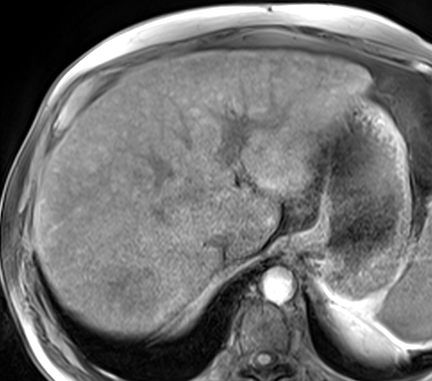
MRI abdomen, liver protocol with an extracellular gadolinium agent, six axial images at one level of the liver.
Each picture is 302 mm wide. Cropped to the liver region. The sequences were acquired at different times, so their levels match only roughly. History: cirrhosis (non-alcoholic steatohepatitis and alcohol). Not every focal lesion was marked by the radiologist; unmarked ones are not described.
1. Fat-suppressed T1 before contrast. A lesion of 17 mm in segment 8 is about isointense to the liver on pre-contrast T1.
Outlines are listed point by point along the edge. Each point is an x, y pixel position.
Outline of the lesion: 116,176 121,176 127,181 127,189 123,191 113,189 112,180.
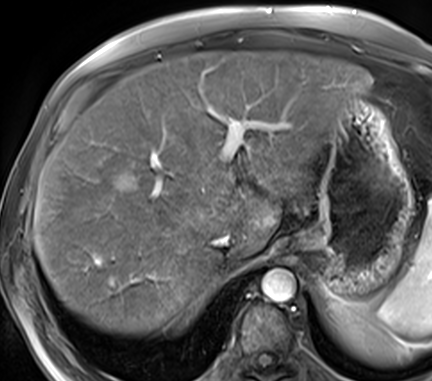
2. T1 fat-sat after contrast, arterial phase. The lesion is hyperenhancing in the arterial phase. The outline of the lesion runs through 125,174 135,178 135,187 133,189 118,189 115,187 115,182.
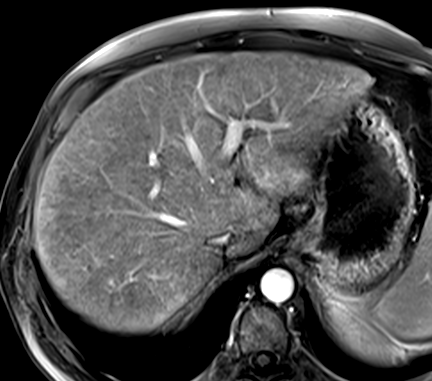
3. Fat-suppressed T1, portal venous phase. The lesion cannot be told from the liver in the portal venous phase.
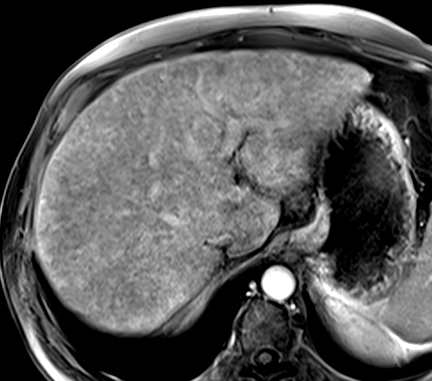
4. Fat-suppressed T1, delayed phase. The lesion cannot be told from the liver in the delayed phase.
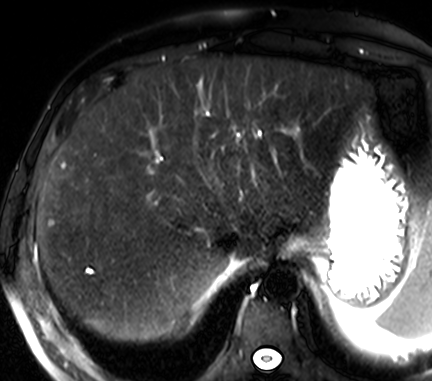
5. Fat-suppressed T2. The lesion has no correlate on T2.
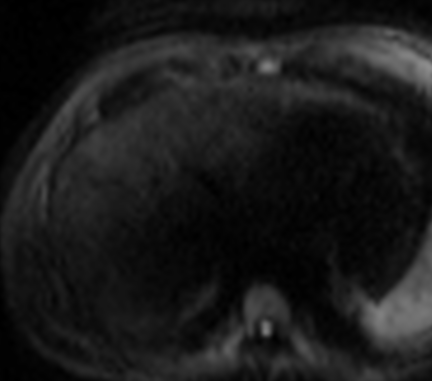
6. Diffusion-weighted, high b-value (b = 800 s/mm²). The lesion is not visible on high b-value diffusion.
Major features: arterial phase hyperenhancement. LI-RADS LR-3. The radiologist's working diagnosis was a dysplastic nodule.